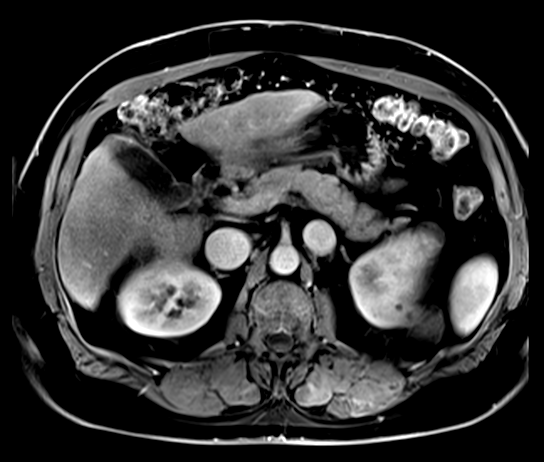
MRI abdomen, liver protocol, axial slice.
Fat-suppressed T1, portal venous phase.
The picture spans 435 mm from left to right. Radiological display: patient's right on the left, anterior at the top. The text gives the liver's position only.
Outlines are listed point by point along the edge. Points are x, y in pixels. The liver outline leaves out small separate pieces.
The outline of the liver runs through 111,136 121,136 122,139 121,142 113,148 110,155 111,164 115,170 125,180 134,183 150,195 158,208 169,217 176,218 178,220 197,220 200,223 200,236 192,259 165,258 164,252 157,246 135,246 129,248 116,266 111,270 103,291 96,298 96,303 94,305 90,305 76,295 70,284 65,279 64,269 62,267 62,256 60,254 60,231 69,213 77,187 84,177 87,167 92,158 104,147 104,143. Another part of it: 292,92 308,92 316,96 318,101 309,110 290,122 283,130 266,133 264,135 257,135 255,137 227,140 217,147 210,147 208,145 195,142 181,131 180,128 185,124 204,119 220,109 237,106 245,101 249,101 255,97 264,96 266,94 289,94.